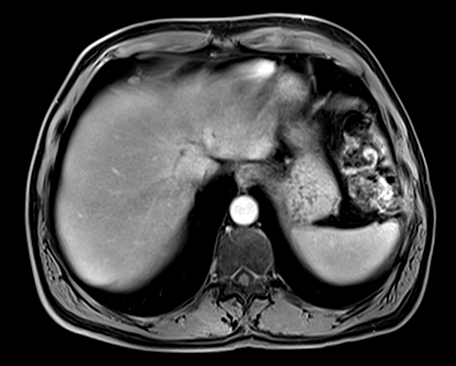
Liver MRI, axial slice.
Fat-suppressed T1, portal venous phase.
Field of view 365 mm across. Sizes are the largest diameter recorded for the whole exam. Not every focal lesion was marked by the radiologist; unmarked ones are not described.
- Impression: No HCC was found on this exam. No cirrhosis was recorded.